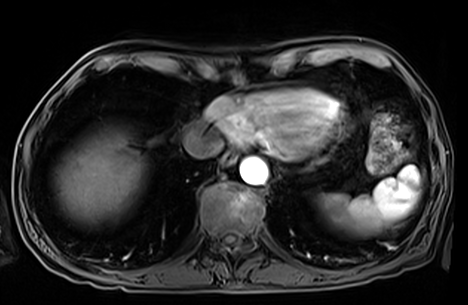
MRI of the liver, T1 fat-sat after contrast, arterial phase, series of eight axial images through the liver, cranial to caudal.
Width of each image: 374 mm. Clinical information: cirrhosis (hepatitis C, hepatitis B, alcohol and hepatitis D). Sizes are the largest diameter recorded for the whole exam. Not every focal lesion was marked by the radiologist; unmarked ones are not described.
1.
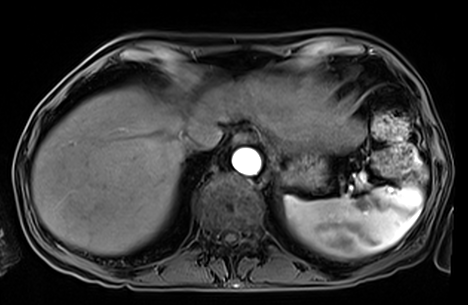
2.
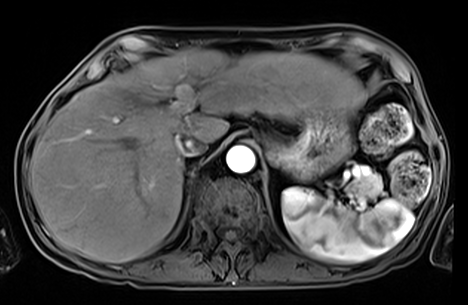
3.
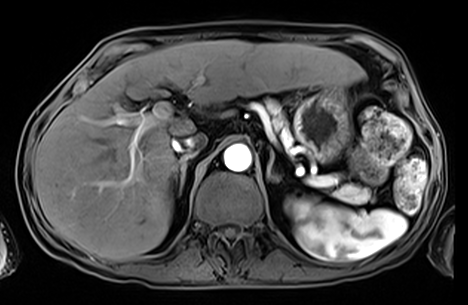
4.
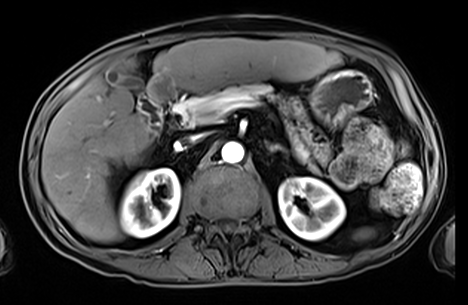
5. A 2.6 cm segment III nodule shows faint arterial phase hyperenhancement.
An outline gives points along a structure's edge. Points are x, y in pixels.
The outline of the 26 mm nodule in segment III runs through (157, 72) (167, 72) (177, 85) (178, 96) (174, 102) (169, 104) (157, 104) (145, 93) (145, 86) (148, 80).
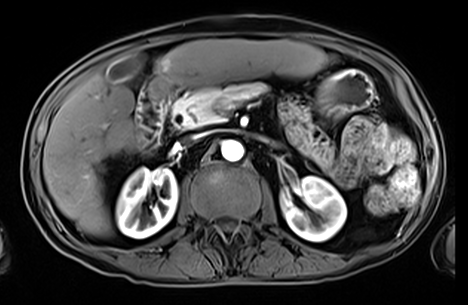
6. The 26 mm nodule in segment III is seen again. Outline of the 26 mm nodule in segment III: (156, 75) (164, 75) (171, 79) (168, 95) (162, 100) (155, 99) (149, 95) (146, 90) (148, 81). A 1.2 cm nodule in segment III is hyperenhancing in the arterial phase. The outline of the 12 mm nodule in segment III runs through (165, 58) (169, 58) (169, 67) (166, 71) (163, 71) (161, 69) (161, 61).
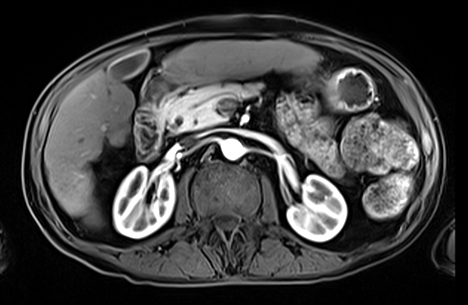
7.
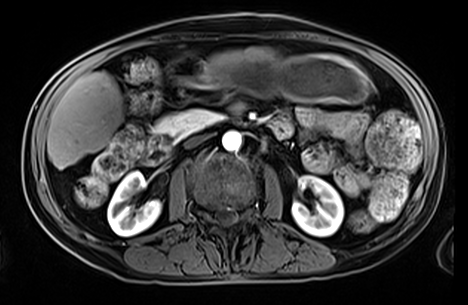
8.
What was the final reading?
Two lesions marked on this exam: nodule of 2.6 cm in segment III, LR-5, biopsy-proven HCC; 1.2 cm nodule in segment III, LR-4, presumed dysplastic nodule. Recorded pattern: single tumor; Barcelona criteria: early stage. The radiologist recorded extensive cirrhotic distortion and a nodular contour.